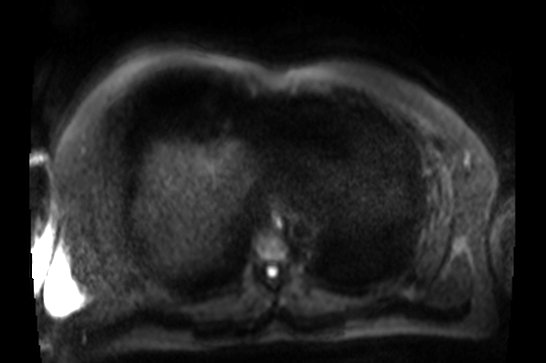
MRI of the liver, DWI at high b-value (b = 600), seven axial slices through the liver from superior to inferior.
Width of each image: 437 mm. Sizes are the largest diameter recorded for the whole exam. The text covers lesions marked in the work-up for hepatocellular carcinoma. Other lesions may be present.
Image 1
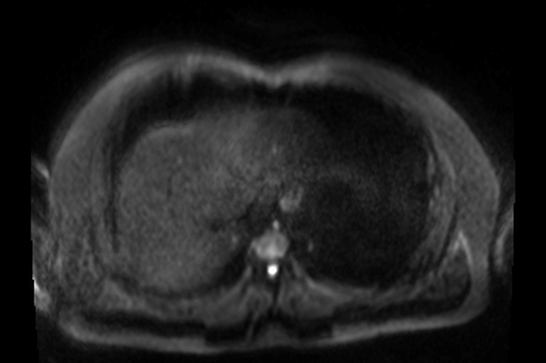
Image 2
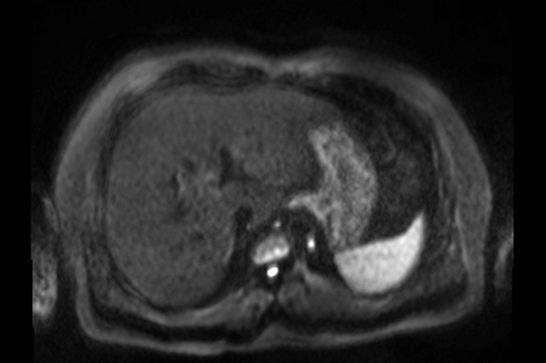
Image 3
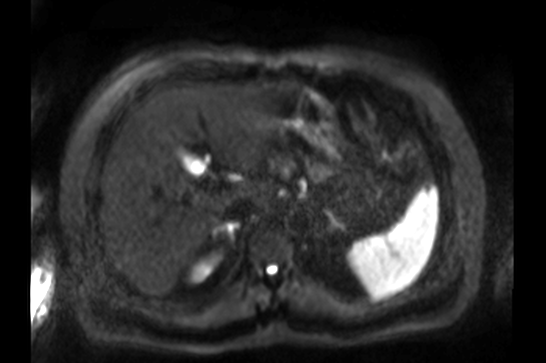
Image 4
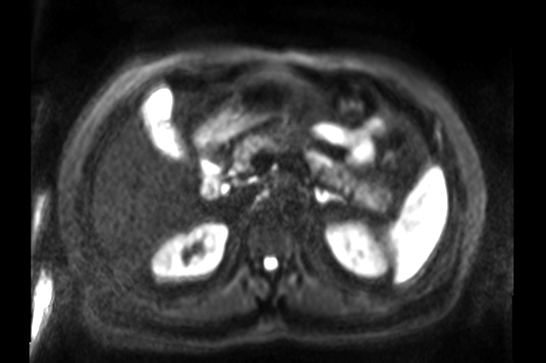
Image 5
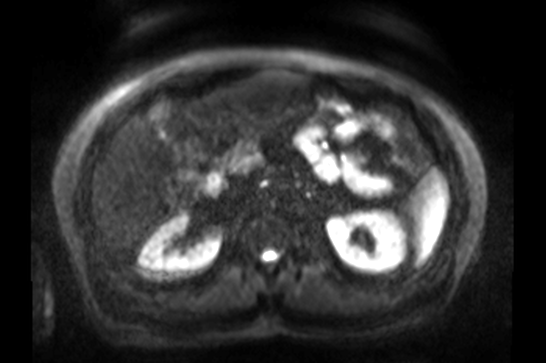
Image 6
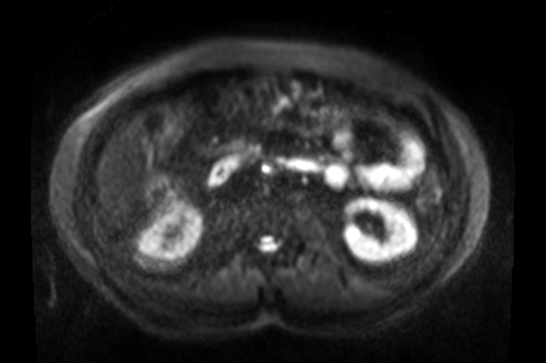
Image 7
Summary: This patient had no HCC. Background: cirrhosis.